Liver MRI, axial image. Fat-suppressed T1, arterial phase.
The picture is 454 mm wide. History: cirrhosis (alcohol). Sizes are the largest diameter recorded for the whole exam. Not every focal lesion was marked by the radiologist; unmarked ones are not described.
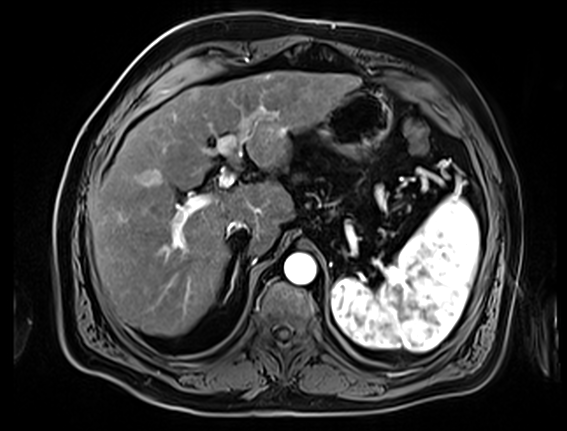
Reading: 48 mm mass in segment V. It enhances more than the liver in the arterial phase. It is cut away from its widest part here.